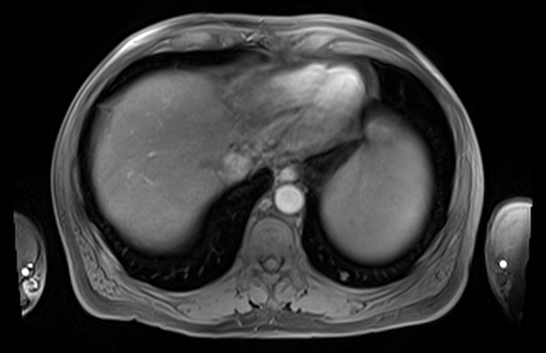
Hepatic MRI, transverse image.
T1 fat-sat after contrast, arterial phase.
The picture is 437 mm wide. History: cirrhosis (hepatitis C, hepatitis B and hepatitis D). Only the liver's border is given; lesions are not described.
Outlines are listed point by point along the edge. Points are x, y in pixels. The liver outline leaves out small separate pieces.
The liver's border passes through (167, 67) (180, 67) (182, 69) (220, 69) (223, 67) (229, 71) (238, 87) (243, 92) (246, 100) (264, 118) (269, 134) (269, 150) (266, 159) (251, 175) (221, 192) (214, 199) (202, 217) (192, 241) (177, 256) (173, 258) (155, 258) (141, 251) (141, 249) (130, 241) (109, 219) (106, 212) (99, 204) (99, 200) (94, 192) (92, 184) (92, 168) (94, 165) (96, 136) (113, 101) (127, 89).